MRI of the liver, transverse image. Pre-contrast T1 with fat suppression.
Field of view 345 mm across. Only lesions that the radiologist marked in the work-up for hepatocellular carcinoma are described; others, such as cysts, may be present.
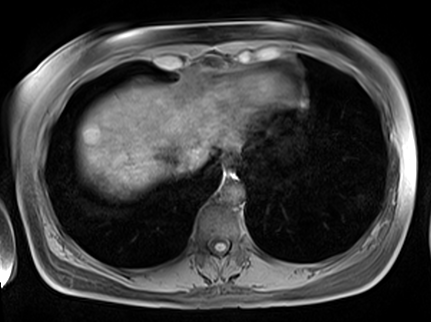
{"findings": "There is a 16 mm lesion in segment 8. It has high signal on pre-contrast T1.",
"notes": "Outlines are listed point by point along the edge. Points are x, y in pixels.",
"position": "Outline of the lesion: (89, 127) (94, 127) (99, 130) (98, 140) (91, 144) (84, 140) (84, 132)."}